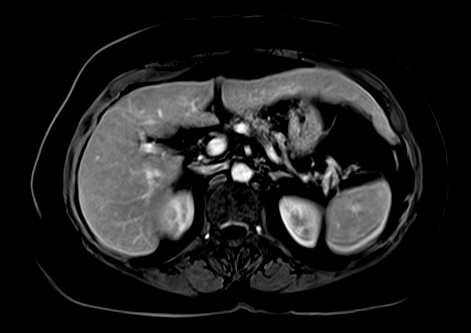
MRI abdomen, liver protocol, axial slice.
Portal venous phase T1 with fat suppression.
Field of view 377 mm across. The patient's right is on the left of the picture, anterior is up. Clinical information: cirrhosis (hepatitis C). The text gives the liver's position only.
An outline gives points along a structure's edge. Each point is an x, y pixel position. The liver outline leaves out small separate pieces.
The outline of the liver runs through 182,84 210,84 215,86 212,91 212,98 205,104 202,111 215,118 216,122 191,126 189,128 180,123 175,127 170,135 148,134 144,136 140,143 140,149 142,151 159,151 168,157 177,157 180,161 180,171 168,189 160,195 154,208 154,215 157,222 156,245 148,251 126,251 103,240 93,228 84,212 83,199 81,197 81,165 102,120 111,109 135,93 144,90 156,90 170,86 180,86. A separate part of the liver in this plane: 293,71 332,72 359,87 371,98 380,111 396,139 395,141 388,139 381,132 374,122 374,118 367,110 359,104 347,99 323,98 312,94 294,95 275,99 267,104 247,110 231,110 227,107 227,104 224,101 224,85 222,83 227,81 229,83 256,83 258,81 267,81 272,78 290,74.